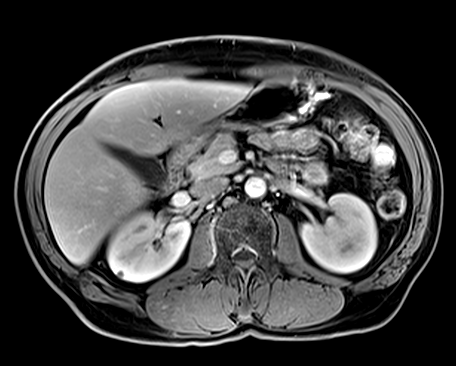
Hepatic MRI, axial image.
T1 fat-sat after contrast, portal venous phase.
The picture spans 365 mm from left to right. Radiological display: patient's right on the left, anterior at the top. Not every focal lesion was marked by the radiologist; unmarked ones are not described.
Impression: This patient had no HCC. Chronic liver disease without cirrhosis.
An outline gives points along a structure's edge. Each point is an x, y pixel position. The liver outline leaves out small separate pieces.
Liver outline: 140,83 215,83 232,84 234,86 249,86 242,96 226,109 195,123 168,144 149,152 132,149 117,141 108,140 99,135 95,135 93,140 98,149 142,191 144,199 136,208 129,208 123,211 110,222 108,227 102,233 99,241 86,258 82,261 74,260 68,256 56,238 56,233 48,216 47,184 51,164 62,144 88,122 100,103 110,93 122,87.